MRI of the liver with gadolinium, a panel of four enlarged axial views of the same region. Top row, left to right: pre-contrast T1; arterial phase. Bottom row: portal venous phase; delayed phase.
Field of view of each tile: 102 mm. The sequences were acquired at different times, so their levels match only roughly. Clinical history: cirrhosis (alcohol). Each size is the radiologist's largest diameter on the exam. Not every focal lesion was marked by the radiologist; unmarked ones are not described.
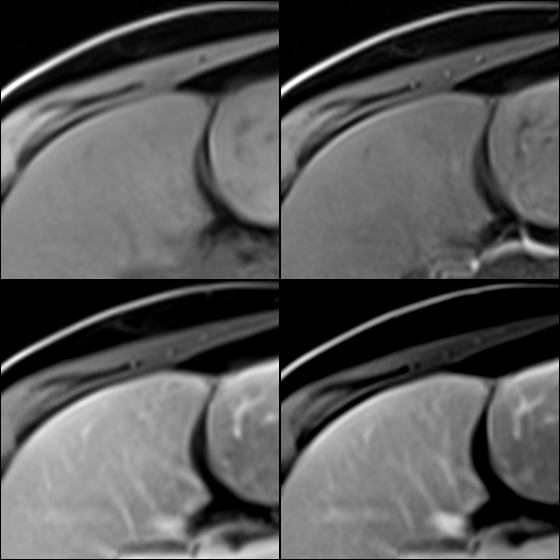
{"impression": "This patient had no HCC."}